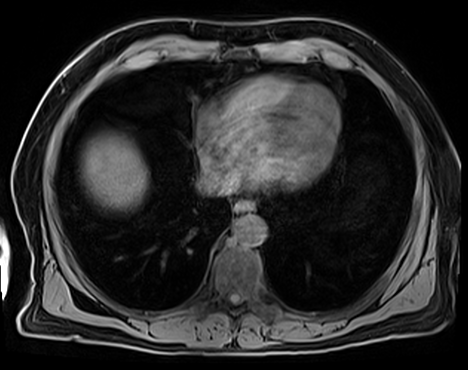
Hepatic MRI, fat-suppressed T1 before contrast, series of seven axial images through the liver, cranial to caudal.
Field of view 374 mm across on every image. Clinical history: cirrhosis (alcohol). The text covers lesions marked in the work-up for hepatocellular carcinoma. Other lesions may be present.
Image 1
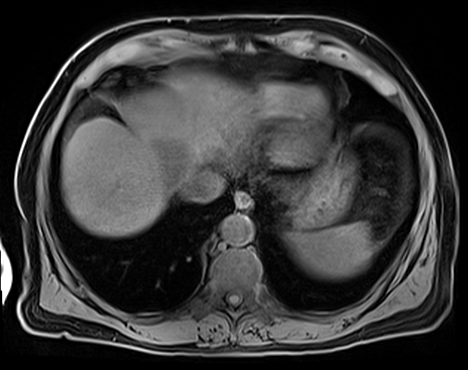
Image 2
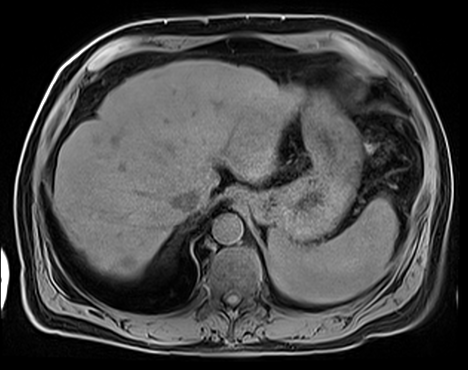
Image 3: A nodule of 1.2 cm in segment 8 is hypointense on pre-contrast T1. A 1.5 cm nodule in segment 7 is hypointense on pre-contrast T1.
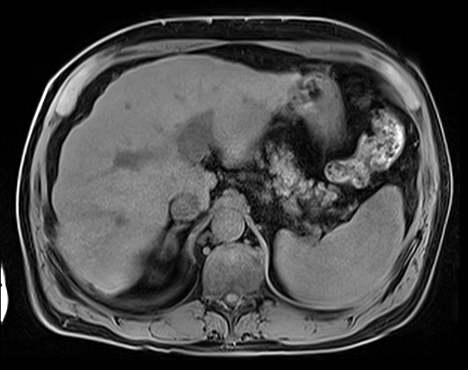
Image 4
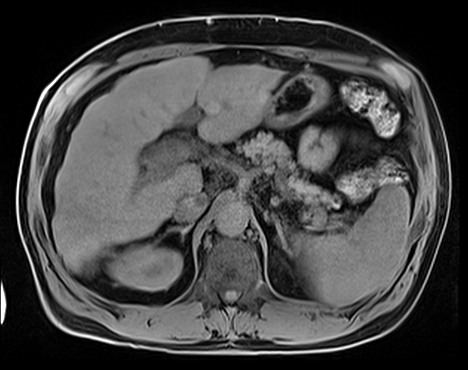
Image 5: A 1.6 cm nodule in segment 3 can be seen on pre-contrast T1.
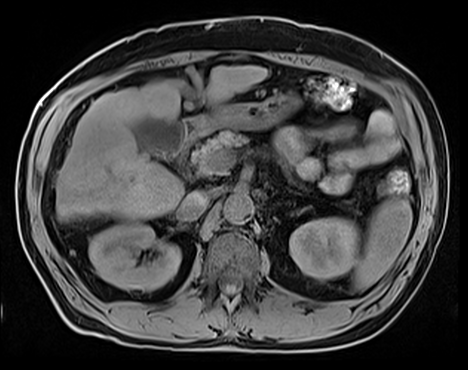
Image 6
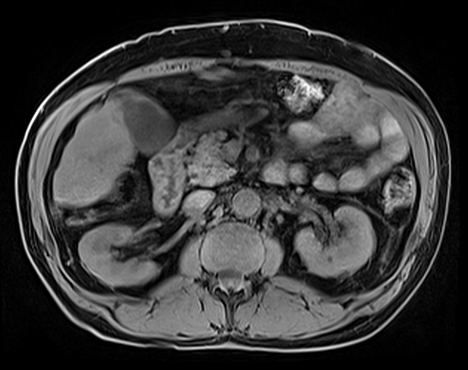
Image 7
FINDINGS: The 1.0 cm nodule in segment 6 has no correlate on pre-contrast T1.
Impression: Four lesions marked on this exam: nodule of 1.2 cm in segment 8, LR-2, hemangioma; 1.0 cm segment 6 nodule, LR-2, hemangioma; 1.5 cm segment 7 nodule, LR-2, hemangioma; nodule of 1.6 cm in segment 3, LR-4, biopsy-proven HCC. Recorded pattern: single tumor; Barcelona criteria: very early stage. The radiologist recorded moderate cirrhotic distortion.